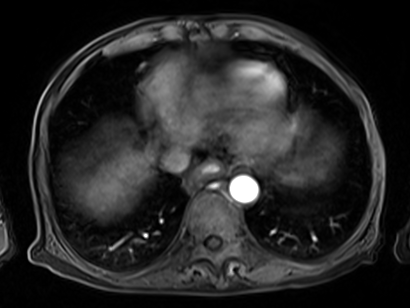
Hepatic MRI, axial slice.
Fat-suppressed T1, arterial phase.
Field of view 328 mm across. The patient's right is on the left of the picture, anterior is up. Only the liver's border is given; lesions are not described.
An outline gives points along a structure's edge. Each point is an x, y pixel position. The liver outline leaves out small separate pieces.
The outline of the liver runs through (261, 104) (270, 105) (282, 119) (298, 119) (301, 125) (301, 134) (306, 143) (314, 148) (325, 146) (328, 149) (328, 158) (316, 174) (296, 180) (281, 180) (270, 169) (259, 168) (247, 158) (237, 137) (236, 118) (242, 111) (254, 105). Another part of it: (153, 140) (155, 142) (155, 150) (151, 158) (146, 161) (152, 172) (147, 179) (133, 192) (126, 204) (117, 212) (106, 214) (97, 209) (89, 200) (87, 190) (92, 183) (100, 179) (103, 167) (115, 158) (121, 156) (126, 150) (141, 152).